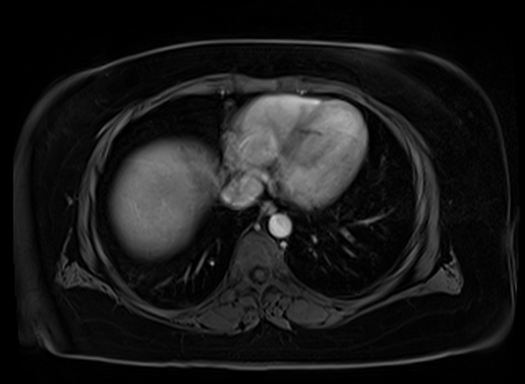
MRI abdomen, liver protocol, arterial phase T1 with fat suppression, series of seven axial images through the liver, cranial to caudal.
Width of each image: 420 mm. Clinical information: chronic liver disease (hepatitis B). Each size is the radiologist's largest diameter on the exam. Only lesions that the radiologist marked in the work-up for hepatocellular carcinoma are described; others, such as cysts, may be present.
Image 1
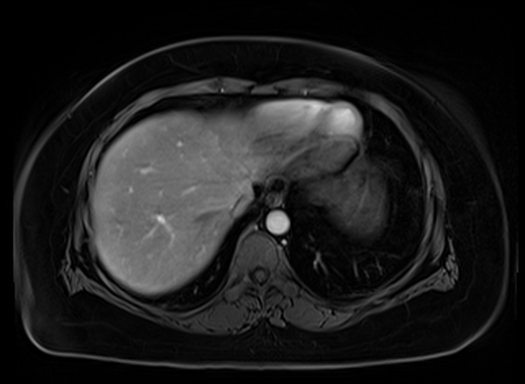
Image 2
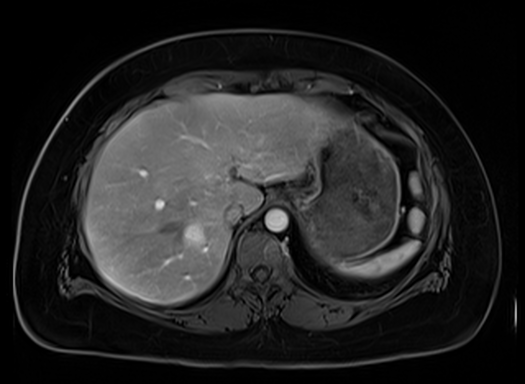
Image 3: A lesion of 21 mm in segment 7 shows arterial phase hyperenhancement.
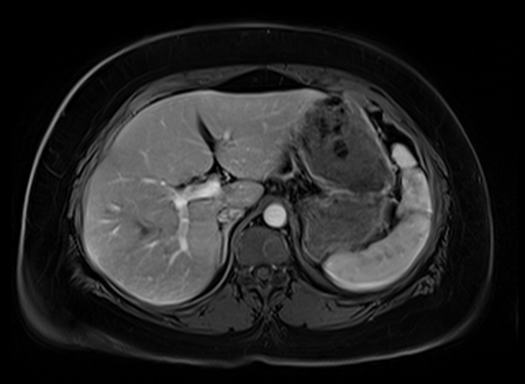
Image 4
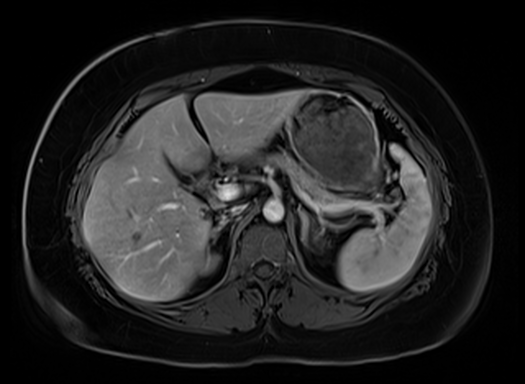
Image 5: A 14 mm lesion in segment 5 is darker than the liver in the arterial phase.
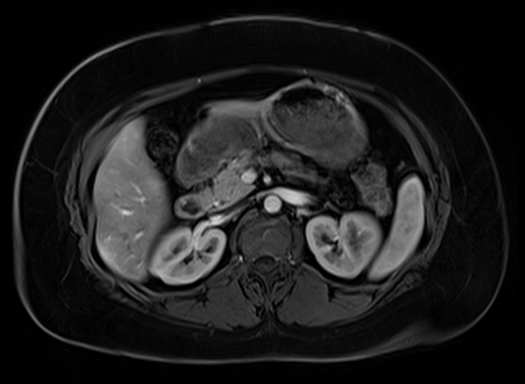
Image 6
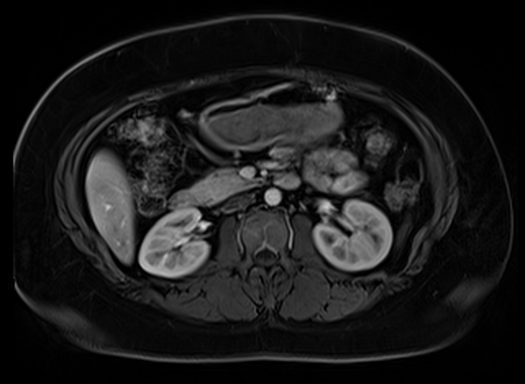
Image 7
{"impression": "Two lesions marked on this exam: lesion of 21 mm in segment 7, LR-5, biopsy-proven HCC; 14 mm lesion in segment 5, LR-2, hemangioma. Recorded pattern: single tumor; Barcelona criteria: early stage. Background liver as recorded for the exam: no cirrhotic distortion."}